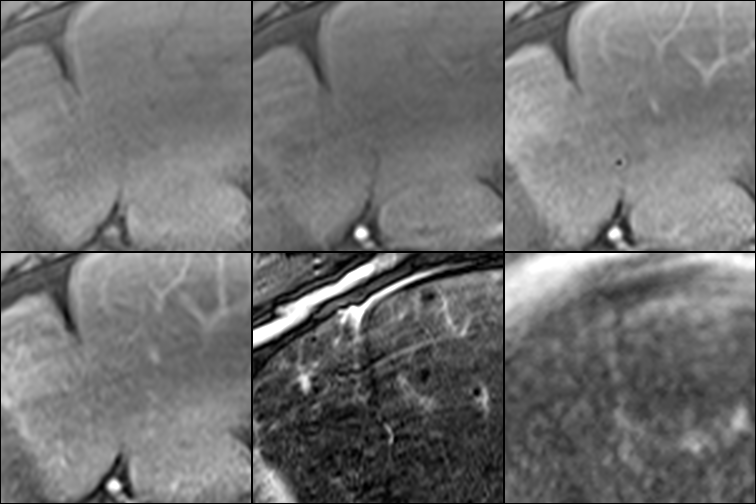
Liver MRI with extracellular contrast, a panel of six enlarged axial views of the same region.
Top row, left to right: pre-contrast T1; arterial phase; portal venous phase. Bottom row: delayed phase; T2 with incomplete fat suppression; high-b DWI.
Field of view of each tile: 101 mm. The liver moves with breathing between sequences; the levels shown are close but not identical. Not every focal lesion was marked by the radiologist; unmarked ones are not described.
Impression: No hepatocellular carcinoma was diagnosed in this patient. Known cirrhosis.